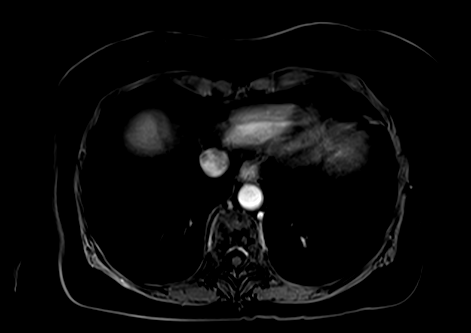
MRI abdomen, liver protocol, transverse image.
Fat-suppressed T1, portal venous phase.
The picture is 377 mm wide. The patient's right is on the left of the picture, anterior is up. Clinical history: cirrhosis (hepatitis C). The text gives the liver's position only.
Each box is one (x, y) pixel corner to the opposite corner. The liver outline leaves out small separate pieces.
The liver lies within (276, 121) to (368, 177). A separate part of the liver in this plane: (121, 108) to (190, 157).